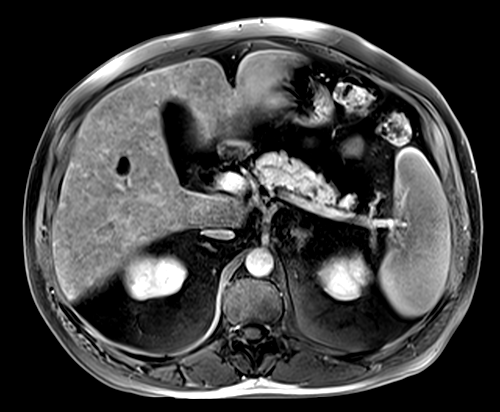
MRI abdomen, liver protocol, transverse image.
Delayed phase T1 with fat suppression.
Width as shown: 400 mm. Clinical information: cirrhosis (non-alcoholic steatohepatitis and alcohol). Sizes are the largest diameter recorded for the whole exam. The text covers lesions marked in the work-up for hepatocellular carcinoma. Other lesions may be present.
There is a 42 mm segment 3 mass. It has nearly the same signal as the liver in the delayed phase. This slice passes off its center. An enhancing capsule in the delayed phase was recorded for this lesion. Washout in the delayed phase was recorded for this lesion and is subtle at most on this image.
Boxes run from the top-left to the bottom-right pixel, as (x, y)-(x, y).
Position of the mass: (251, 65)-(286, 96). Reading of the full exam: LR-5, definitely HCC. HCC by imaging criteria.